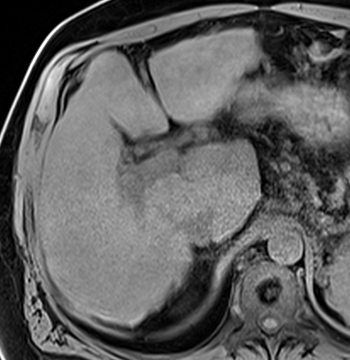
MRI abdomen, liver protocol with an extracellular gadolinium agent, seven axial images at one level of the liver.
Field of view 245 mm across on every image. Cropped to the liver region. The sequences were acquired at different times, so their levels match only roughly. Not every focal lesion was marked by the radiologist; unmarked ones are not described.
1. Fat-suppressed T1 before contrast.
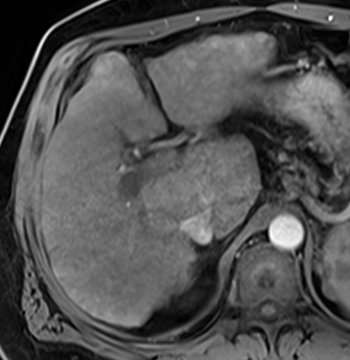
2. T1 fat-sat after contrast, arterial phase.
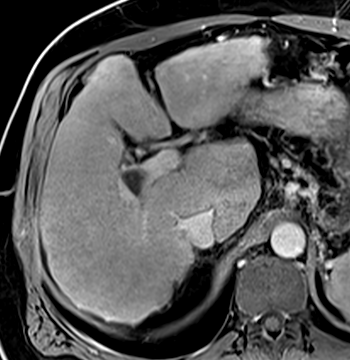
3. Portal venous phase T1 with fat suppression.
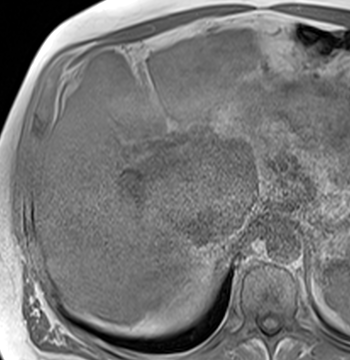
4. T1 in-phase.
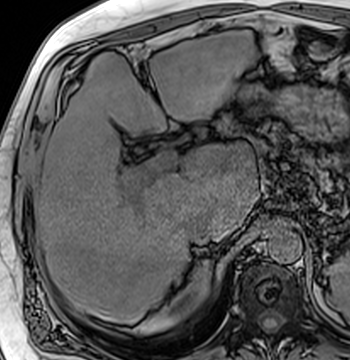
5. Opposed-phase T1.
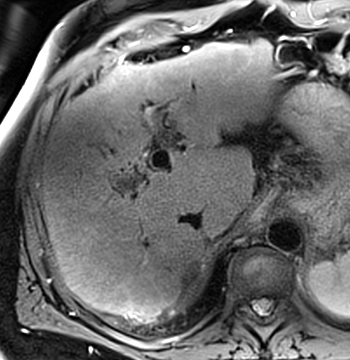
6. T2 fat-sat.
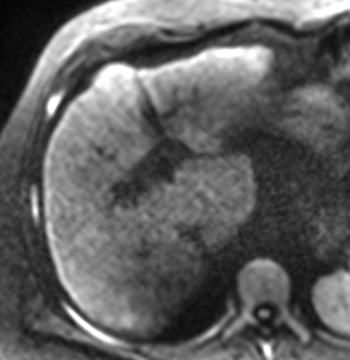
7. DWI at high b-value, b800.
No HCC was found on this exam. Known cirrhosis.